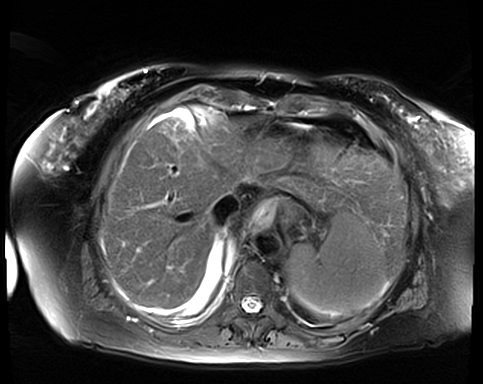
Hepatic MRI, axial slice.
Fat-suppressed T2.
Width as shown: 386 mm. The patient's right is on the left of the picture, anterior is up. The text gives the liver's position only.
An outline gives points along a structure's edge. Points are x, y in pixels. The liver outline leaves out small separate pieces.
The outline of the liver runs through 190,106 216,111 240,135 271,141 318,140 348,144 373,153 391,164 399,172 404,184 402,193 404,196 402,202 402,254 391,275 383,257 383,246 379,232 374,223 362,213 347,207 320,209 289,190 282,189 276,183 244,181 231,192 219,198 210,208 209,219 215,229 204,256 204,271 193,291 180,302 170,305 157,305 135,300 121,286 109,257 109,219 115,205 115,195 129,164 130,157 138,144 161,124 176,121 191,135 202,141 205,140 205,134 197,121 196,113.